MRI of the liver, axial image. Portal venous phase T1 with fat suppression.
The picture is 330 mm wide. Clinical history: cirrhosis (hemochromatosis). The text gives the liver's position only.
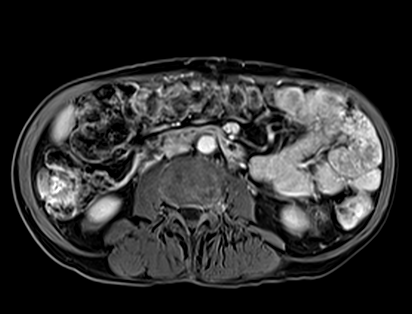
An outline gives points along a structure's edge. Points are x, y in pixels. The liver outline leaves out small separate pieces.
The outline of the liver runs through 69,104 73,105 73,116 71,118 70,126 62,140 54,140 50,133 52,124.